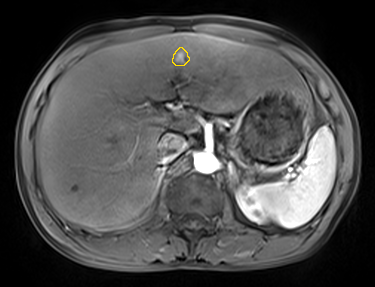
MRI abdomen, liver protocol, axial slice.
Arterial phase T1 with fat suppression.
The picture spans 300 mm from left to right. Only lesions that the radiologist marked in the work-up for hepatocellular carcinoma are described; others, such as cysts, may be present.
FINDINGS: 12 mm observation in segment 2. It shows arterial phase hyperenhancement.
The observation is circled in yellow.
Summary: With all sequences, the radiologist's category is LR-5, definitely HCC. Diagnosed as hepatocellular carcinoma on imaging.